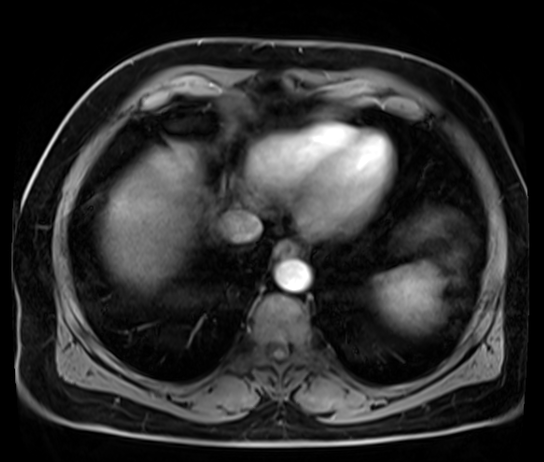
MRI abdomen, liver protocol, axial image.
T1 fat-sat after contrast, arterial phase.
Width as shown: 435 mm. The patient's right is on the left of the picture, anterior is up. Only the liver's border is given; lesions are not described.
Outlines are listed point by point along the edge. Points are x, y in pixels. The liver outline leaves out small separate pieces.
Liver outline: 174,145 192,147 198,153 201,173 199,174 199,183 196,188 196,206 180,239 178,255 169,272 164,277 154,282 142,282 129,273 121,270 110,241 110,221 117,199 133,176 142,167 158,157 170,146.